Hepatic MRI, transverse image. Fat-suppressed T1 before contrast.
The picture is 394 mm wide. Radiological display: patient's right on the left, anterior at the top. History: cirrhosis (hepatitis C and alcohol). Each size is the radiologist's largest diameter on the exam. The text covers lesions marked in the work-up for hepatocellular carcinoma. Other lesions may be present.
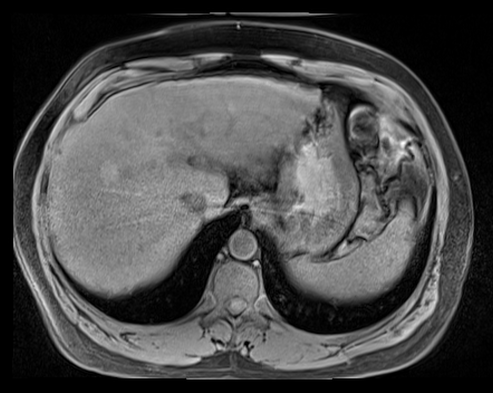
FINDINGS: This image shows an observation in segment 8. It has nearly the same signal as the liver on pre-contrast T1. This slice passes off its center.
Impression: Reading of the full exam: LR-5, definitely HCC. Diagnosed as hepatocellular carcinoma on imaging.